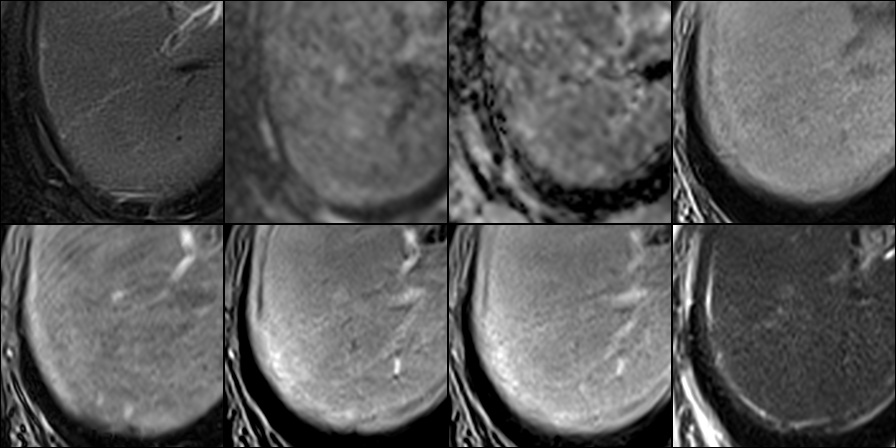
MRI abdomen, liver protocol with an extracellular gadolinium agent, a panel of eight enlarged axial views of the same region.
Tiles from left to right. Upper row: fat-suppressed T2; high-b DWI; ADC map; pre-contrast T1. Lower row: arterial phase; portal venous phase; delayed phase; T2 HASTE.
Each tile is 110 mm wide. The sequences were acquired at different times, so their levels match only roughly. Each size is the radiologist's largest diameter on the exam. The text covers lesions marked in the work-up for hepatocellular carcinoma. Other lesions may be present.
Reading: There is an observation of 9 mm in segment VIII. It is hyperintense on high b-value diffusion. It is hyperenhancing in the arterial phase. It is about isointense to the liver in the portal venous phase and shows no capsule. It has no correlate on T2, on pre-contrast T1 or in the delayed phase. The radiologist also recorded washout in the portal venous phase, which is at most subtle on these views.
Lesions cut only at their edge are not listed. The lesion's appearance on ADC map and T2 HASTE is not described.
Summary: 9 mm observation in segment VIII. Major features: arterial phase hyperenhancement and washout. LI-RADS category LR-4 (probably HCC). The radiologist's working diagnosis was a dysplastic nodule.